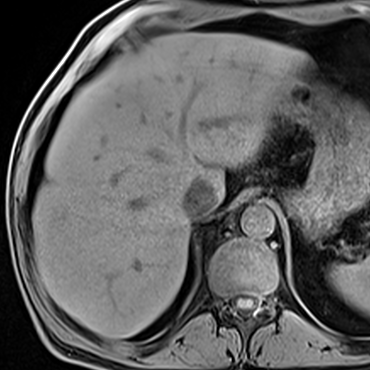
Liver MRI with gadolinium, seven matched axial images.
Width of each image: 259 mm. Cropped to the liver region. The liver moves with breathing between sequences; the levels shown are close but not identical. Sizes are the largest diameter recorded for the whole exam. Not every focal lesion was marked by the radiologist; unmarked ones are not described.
(1/7) Fat-suppressed T1 before contrast.
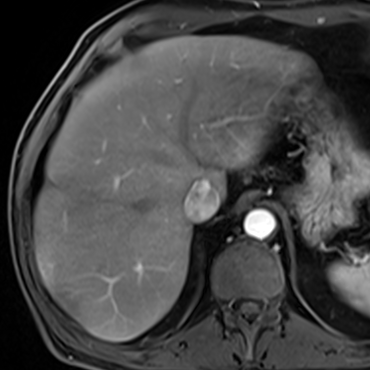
(2/7) T1 fat-sat after contrast, arterial phase.
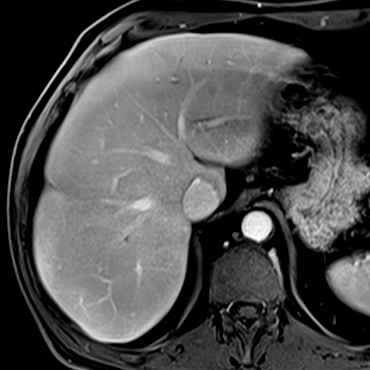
(3/7) Fat-suppressed T1, portal venous phase.
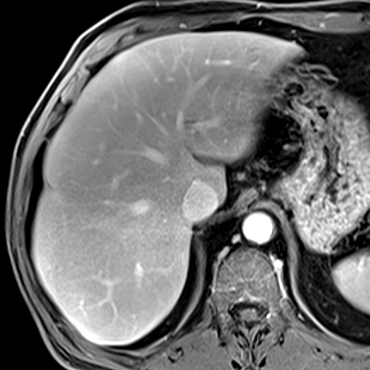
(4/7) Delayed phase T1 with fat suppression.
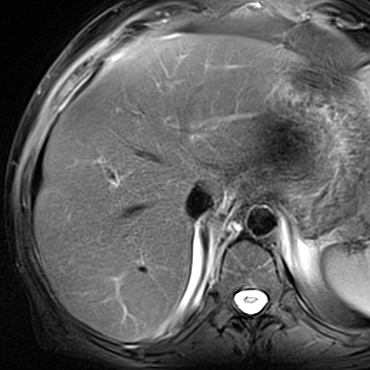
(5/7) T2 with fat suppression.
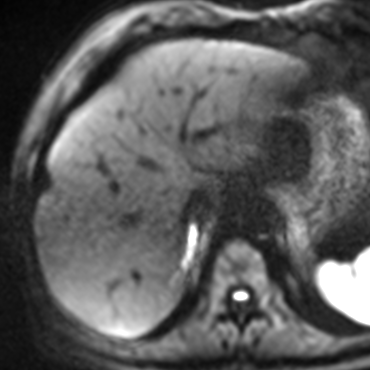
(6/7) Diffusion-weighted, high b-value (b = 800 s/mm²).
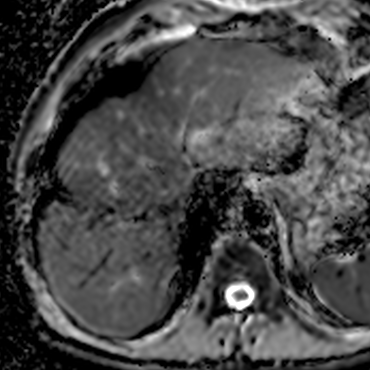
(7/7) ADC map.
Conclusion: No hepatocellular carcinoma was diagnosed in this patient. Known cirrhosis.